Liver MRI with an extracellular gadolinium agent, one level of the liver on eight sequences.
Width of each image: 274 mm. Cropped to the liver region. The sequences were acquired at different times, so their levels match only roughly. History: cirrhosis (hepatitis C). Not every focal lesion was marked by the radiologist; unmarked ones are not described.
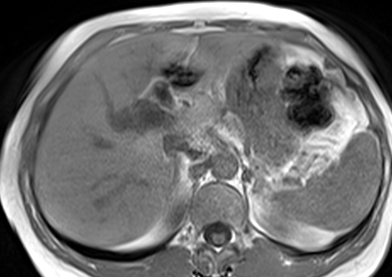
1. T1 in-phase.
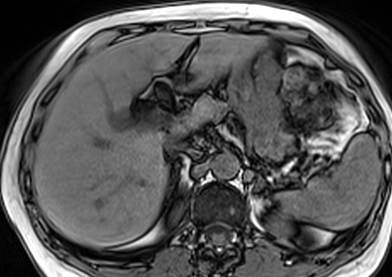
2. Opposed-phase T1.
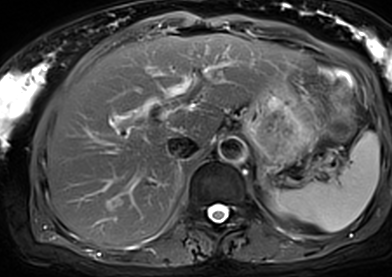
3. Fat-suppressed T2. An observation of 14 mm in segment 6 is hyperintense on T2.
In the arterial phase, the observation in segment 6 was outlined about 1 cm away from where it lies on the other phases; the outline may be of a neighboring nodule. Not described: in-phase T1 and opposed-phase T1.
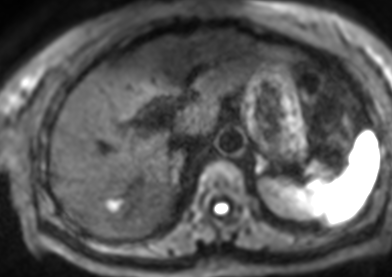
4. Diffusion-weighted, high b-value (b = 800). The observation has high signal on high b-value diffusion.
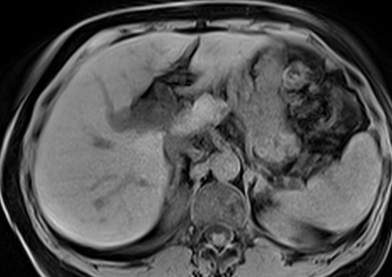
5. Fat-suppressed T1 before contrast. The observation is hypointense on pre-contrast T1.
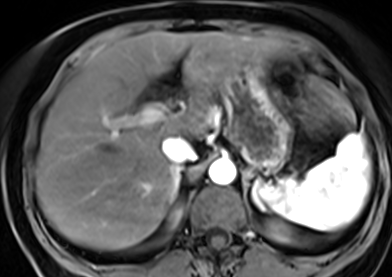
6. Arterial phase T1 with fat suppression. The observation has nearly the same signal as the liver in the arterial phase.
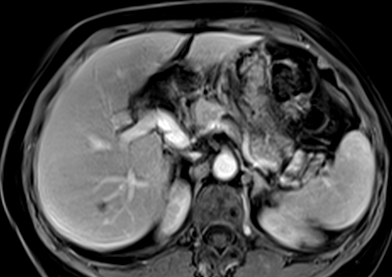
7. Portal venous phase T1 with fat suppression. The observation washes out in the portal venous phase.
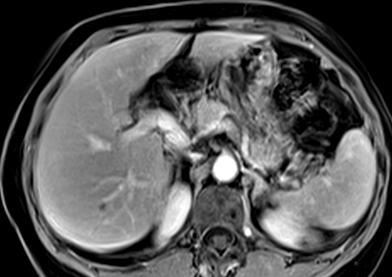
8. Fat-suppressed T1, delayed phase. The observation shows washout in the delayed phase.
IMPRESSION: 14 mm observation in segment 6. LR-M, probably or definitely malignant, not specific for HCC. Biopsy: moderately differentiated hepatocellular carcinoma.